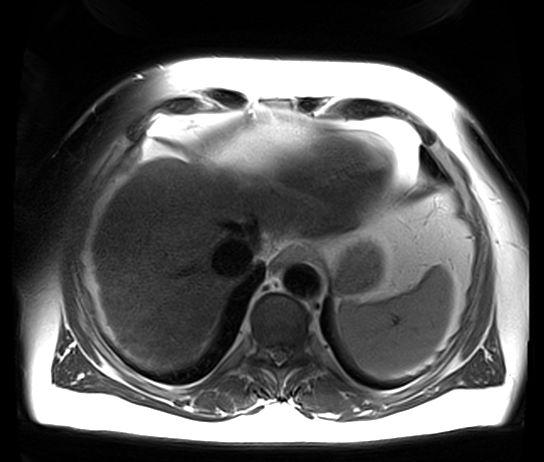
MRI abdomen, liver protocol, axial image.
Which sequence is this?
T2 with incomplete fat suppression.
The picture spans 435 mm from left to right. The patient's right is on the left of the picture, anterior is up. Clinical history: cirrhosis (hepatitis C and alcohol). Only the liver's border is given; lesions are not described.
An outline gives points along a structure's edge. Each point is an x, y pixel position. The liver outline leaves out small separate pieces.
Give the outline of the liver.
The liver's border passes through (151, 155) (172, 155) (202, 162) (209, 167) (234, 163) (248, 172) (253, 172) (262, 178) (276, 182) (284, 190) (307, 199) (338, 220) (335, 231) (330, 236) (306, 238) (286, 228) (261, 229) (253, 211) (239, 218) (221, 219) (218, 222) (216, 234) (204, 253) (199, 258) (182, 265) (181, 270) (192, 271) (213, 267) (221, 269) (226, 276) (233, 276) (234, 278) (219, 296) (216, 320) (207, 336) (206, 345) (194, 362) (180, 367) (150, 364) (140, 359) (121, 343) (108, 322) (108, 312) (91, 270) (91, 247) (108, 205) (118, 195) (126, 180) (133, 174) (136, 165).